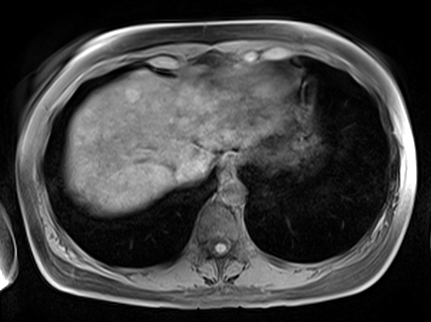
MRI of the liver, transverse image.
Unenhanced T1 fat-sat.
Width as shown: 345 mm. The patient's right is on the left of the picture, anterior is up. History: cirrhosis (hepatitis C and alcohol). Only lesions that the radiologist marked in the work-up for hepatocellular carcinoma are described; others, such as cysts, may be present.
A lesion of 12 mm in segment IV is seen. It has high signal on pre-contrast T1.
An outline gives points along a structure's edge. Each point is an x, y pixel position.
Outline of the lesion: 128,90 135,90 139,94 139,98 133,102 130,102 127,97. With all sequences, the radiologist's category is LR-3, intermediate probability of malignancy. The radiologist's working diagnosis was a dysplastic nodule.